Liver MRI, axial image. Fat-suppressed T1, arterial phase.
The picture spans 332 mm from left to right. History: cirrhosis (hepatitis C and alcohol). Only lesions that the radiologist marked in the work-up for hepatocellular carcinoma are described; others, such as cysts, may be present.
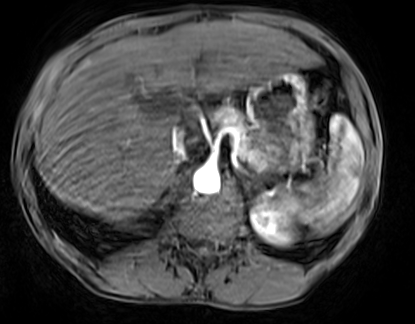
- Findings: Lesion of 11 mm in segment V. It enhances more than the liver in the arterial phase.
- Impression: Reading of the full exam: LR-5, definitely HCC. HCC by imaging criteria.